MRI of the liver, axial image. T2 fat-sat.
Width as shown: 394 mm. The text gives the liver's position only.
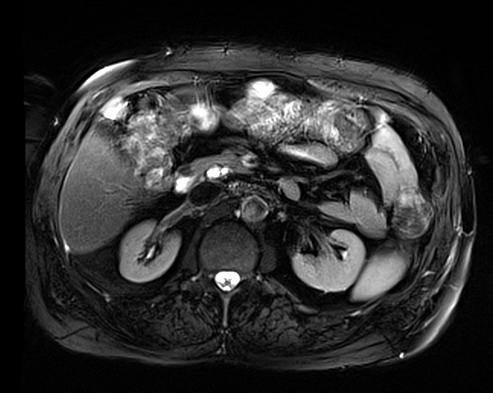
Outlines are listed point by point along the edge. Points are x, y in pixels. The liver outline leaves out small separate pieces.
Liver outline: 91,135 99,141 107,151 113,155 119,164 137,181 137,195 133,208 127,214 122,224 102,245 75,253 70,250 70,247 62,234 59,218 59,198 62,187 68,178 68,173 76,159 76,156.